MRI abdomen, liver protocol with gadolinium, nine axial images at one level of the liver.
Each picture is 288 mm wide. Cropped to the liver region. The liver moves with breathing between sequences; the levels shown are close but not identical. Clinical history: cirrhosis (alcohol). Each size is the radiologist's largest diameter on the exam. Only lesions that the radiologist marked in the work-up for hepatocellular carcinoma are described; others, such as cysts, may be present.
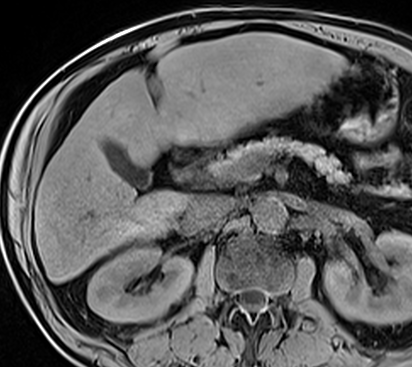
(1/9) Pre-contrast T1 with fat suppression.
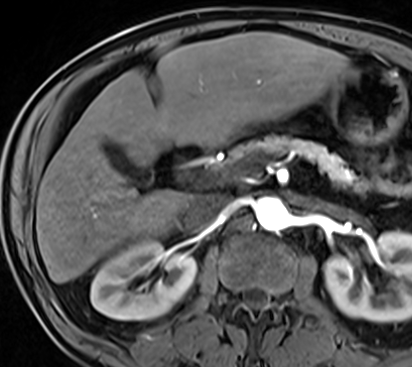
(2/9) Arterial phase, first of three in one breath-hold.
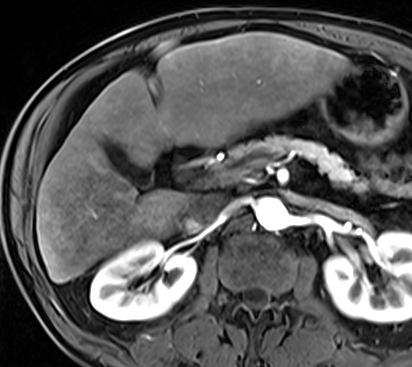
(3/9) Arterial phase, second of three in one breath-hold.
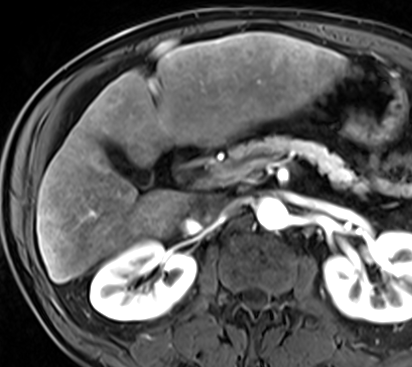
(4/9) Third of three arterial acquisitions.
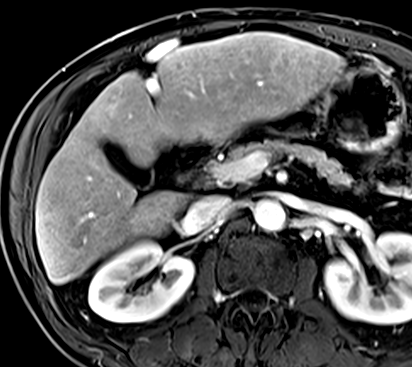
(5/9) T1 fat-sat after contrast, portal venous phase.
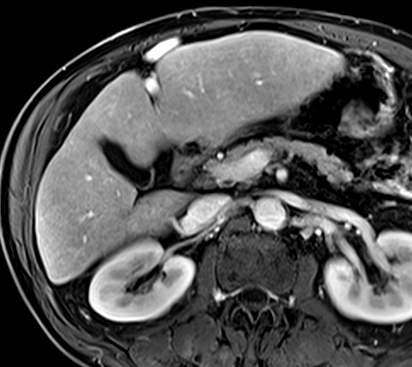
(6/9) T1 fat-sat after contrast, delayed phase.
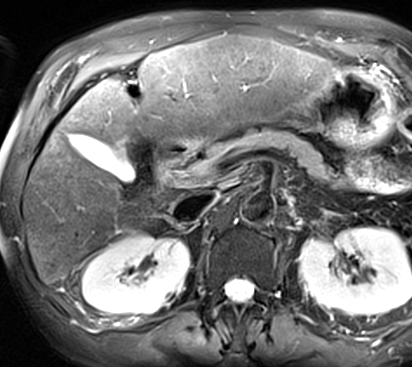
(7/9) T2 with fat suppression.
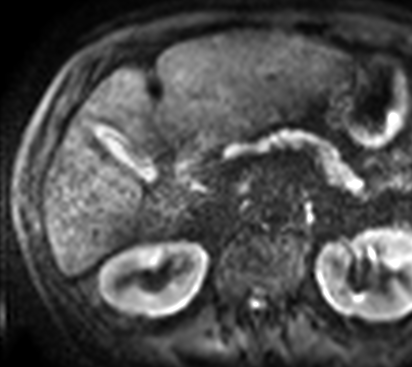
(8/9) Diffusion-weighted, high b-value (b = 800 s/mm²).
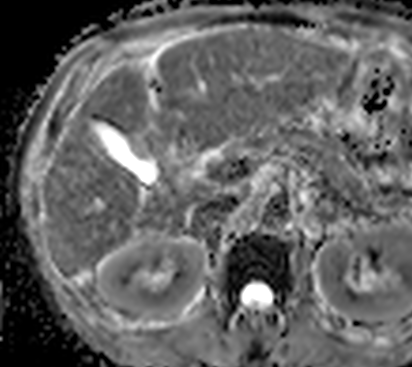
(9/9) Apparent diffusion coefficient map.
Summary: No hepatocellular carcinoma was diagnosed in this patient.